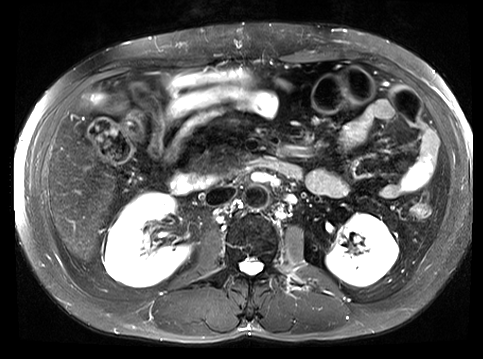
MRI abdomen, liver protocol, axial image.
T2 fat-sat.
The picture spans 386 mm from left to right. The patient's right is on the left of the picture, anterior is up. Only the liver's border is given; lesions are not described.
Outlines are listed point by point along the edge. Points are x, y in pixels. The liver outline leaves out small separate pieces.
The liver's border passes through 66,121 68,122 72,133 86,148 91,160 108,175 109,181 107,203 93,233 95,243 90,255 84,257 77,253 65,238 57,224 53,204 53,164 58,137.